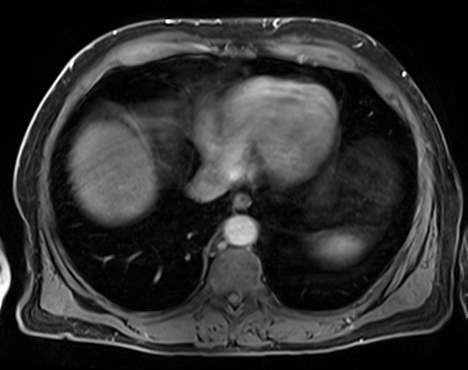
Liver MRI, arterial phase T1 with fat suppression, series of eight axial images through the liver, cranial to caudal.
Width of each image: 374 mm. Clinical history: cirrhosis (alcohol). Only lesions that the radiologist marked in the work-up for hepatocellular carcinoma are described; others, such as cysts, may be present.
Image 1
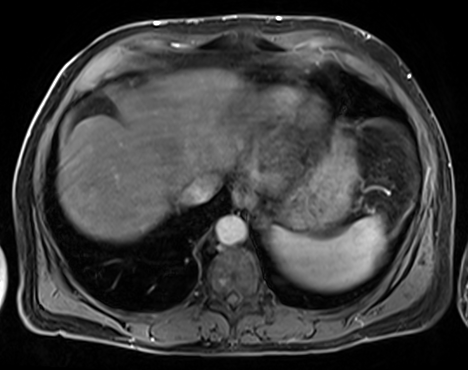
Image 2
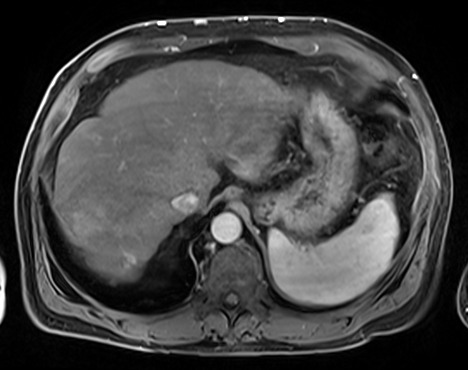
Image 3: A 12 mm segment 8 observation shows peripheral arterial enhancement. A 15 mm observation in segment 7 is brighter than the liver in the arterial phase.
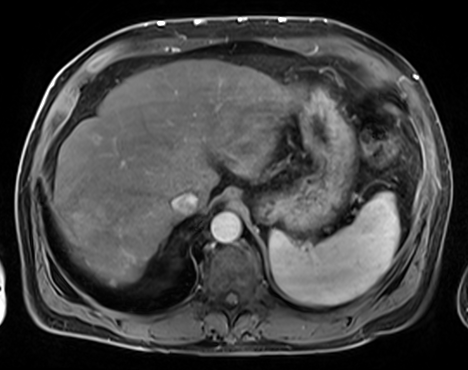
Image 4: The observation in segment 8 is seen again. The observation in segment 7 is seen again.
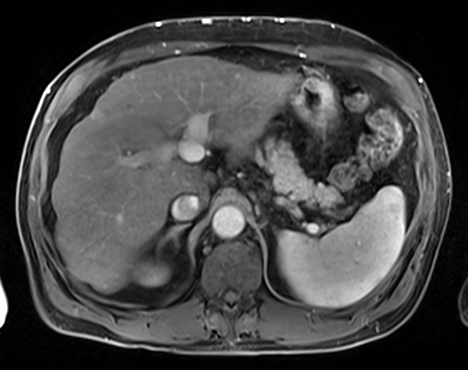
Image 5
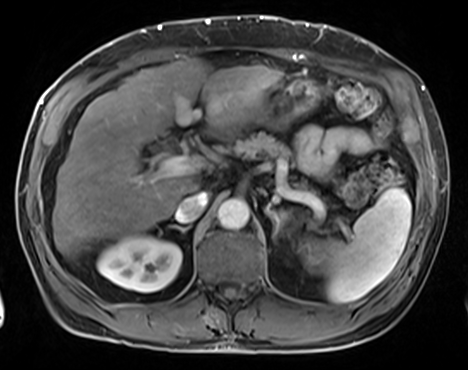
Image 6: A 16 mm segment 3 observation is hyperenhancing in the arterial phase.
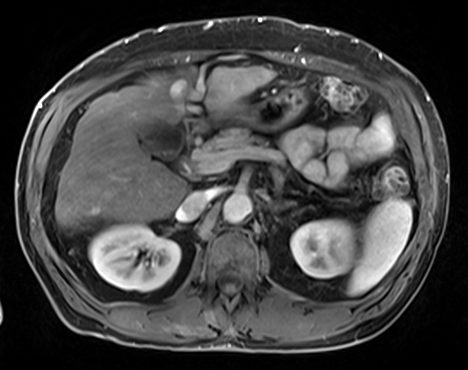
Image 7: An observation of 10 mm in segment 6 is brighter than the liver in the arterial phase.
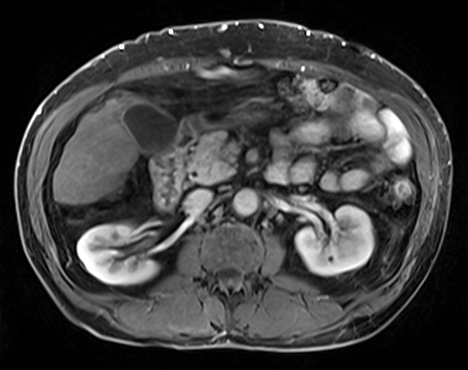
Image 8
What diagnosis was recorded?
Marked on the whole exam (four): 10 mm segment 6 observation, LR-2, hemangioma; 12 mm segment 8 observation, LR-2, hemangioma; 15 mm observation in segment 7, LR-2, hemangioma; 16 mm observation in segment 3, LR-4, biopsy-proven HCC. Recorded pattern: single tumor; Barcelona criteria: very early stage. The radiologist recorded moderate cirrhotic distortion.